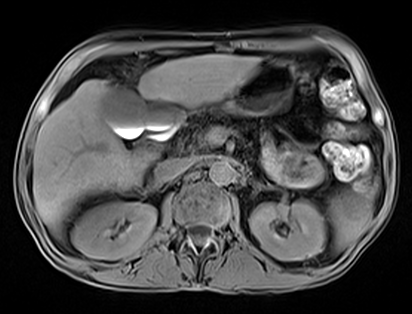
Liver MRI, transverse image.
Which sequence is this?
Pre-contrast T1 with fat suppression.
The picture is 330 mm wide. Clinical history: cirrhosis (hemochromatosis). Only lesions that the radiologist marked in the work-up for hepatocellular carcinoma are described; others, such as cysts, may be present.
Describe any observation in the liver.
15 mm lesion in segment 5. It has low signal on pre-contrast T1. This slice passes off its center.
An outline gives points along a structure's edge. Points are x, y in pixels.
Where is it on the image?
The outline of the lesion runs through (100, 142) (107, 144) (108, 149) (106, 151) (99, 152) (96, 148).